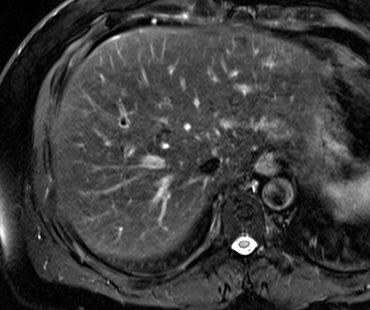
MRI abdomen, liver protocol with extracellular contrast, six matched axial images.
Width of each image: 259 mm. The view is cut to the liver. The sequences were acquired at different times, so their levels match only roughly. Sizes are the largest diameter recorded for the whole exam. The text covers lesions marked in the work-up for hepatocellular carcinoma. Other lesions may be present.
(1/6) T2 with fat suppression.
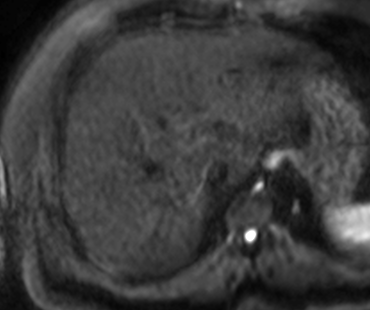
(2/6) DWI at high b-value (b = 600 s/mm²).
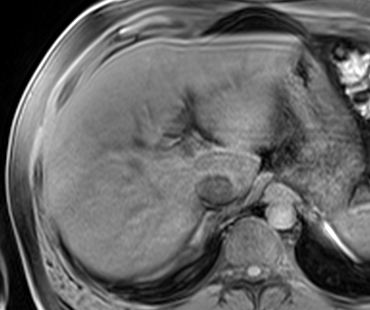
(3/6) Fat-suppressed T1 before contrast.
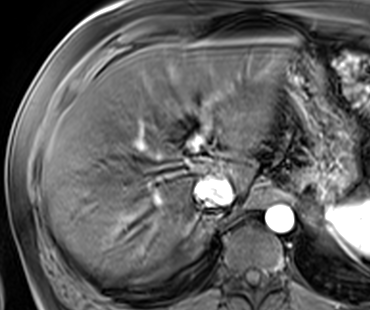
(4/6) T1 fat-sat after contrast, arterial phase.
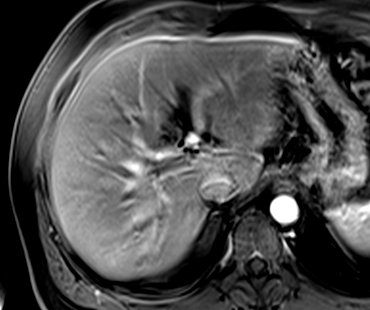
(5/6) Portal venous phase T1 with fat suppression.
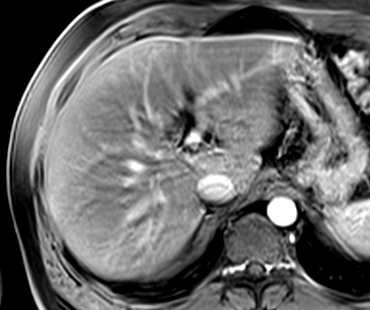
(6/6) T1 fat-sat after contrast, delayed phase.
No hepatocellular carcinoma was diagnosed in this patient. The liver is cirrhotic.